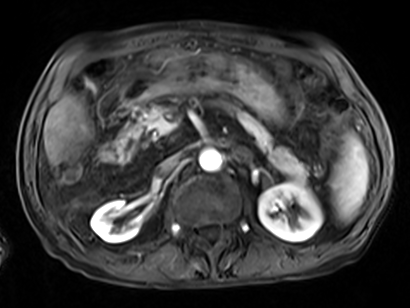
MRI of the liver, axial image.
Arterial phase T1 with fat suppression.
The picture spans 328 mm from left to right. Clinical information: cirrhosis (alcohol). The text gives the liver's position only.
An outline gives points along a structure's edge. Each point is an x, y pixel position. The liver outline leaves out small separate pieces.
The outline of the liver runs through 70,95 83,96 84,114 89,128 89,138 86,145 78,155 57,166 50,160 49,150 45,139 45,127 52,107.